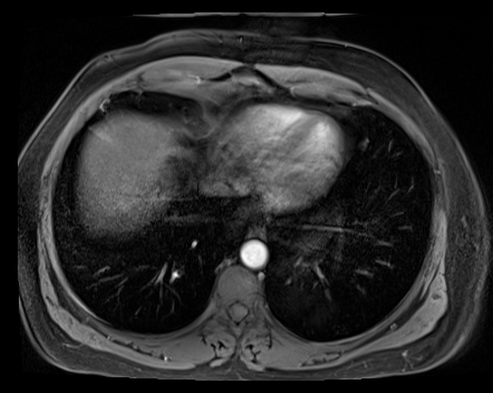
MRI abdomen, liver protocol, transverse image.
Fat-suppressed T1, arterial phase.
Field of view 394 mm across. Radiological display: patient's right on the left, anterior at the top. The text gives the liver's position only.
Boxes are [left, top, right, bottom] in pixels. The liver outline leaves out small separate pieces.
The liver lies within [84, 114, 181, 237].